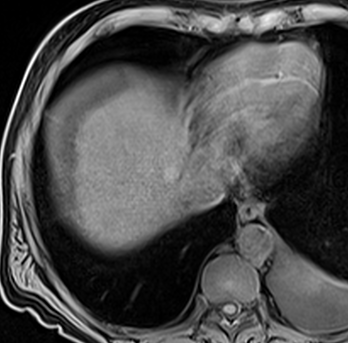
MRI of the liver with an extracellular gadolinium agent, eleven axial images at one level of the liver.
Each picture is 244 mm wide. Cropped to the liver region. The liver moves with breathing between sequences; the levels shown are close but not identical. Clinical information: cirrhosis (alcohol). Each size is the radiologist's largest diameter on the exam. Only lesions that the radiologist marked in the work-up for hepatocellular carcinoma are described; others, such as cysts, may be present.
1. Fat-suppressed T1 before contrast. A lesion of 16 mm in segment VIII is hyperintense on pre-contrast T1.
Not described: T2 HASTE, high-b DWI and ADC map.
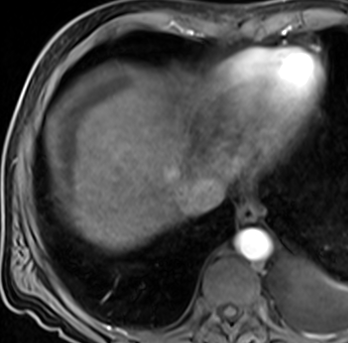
2. Arterial phase, first of three in one breath-hold.
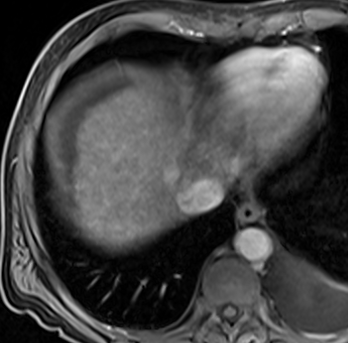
3. Second of three arterial acquisitions.
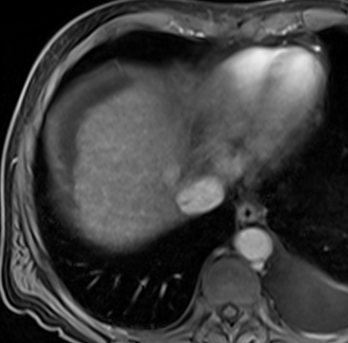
4. Third of three arterial acquisitions. The lesion is brighter than the liver in the arterial phase.
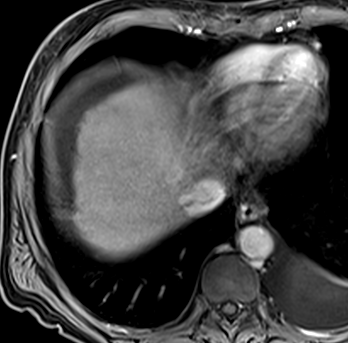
5. Portal venous phase T1 with fat suppression. The lesion is about isointense to the liver in the portal venous phase.
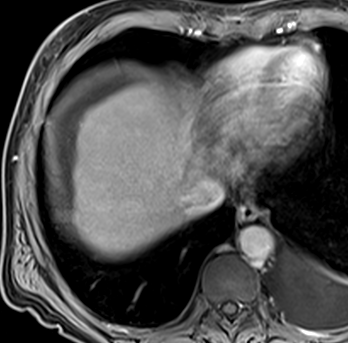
6. T1 fat-sat after contrast, delayed phase. The lesion has nearly the same signal as the liver in the delayed phase.
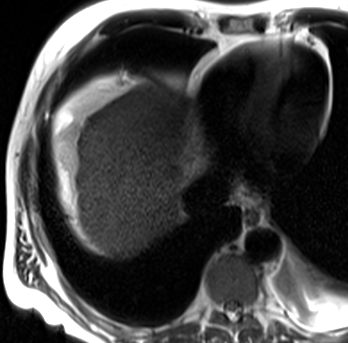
7. Single-shot T2 without fat suppression.
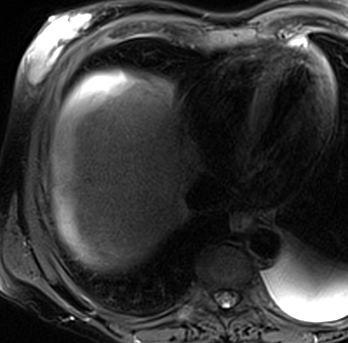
8. T2 with fat suppression. The lesion is not visible on T2.
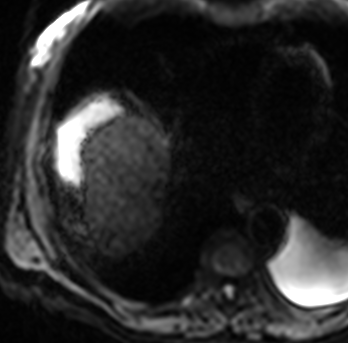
9. Diffusion-weighted, low b-value, b50.
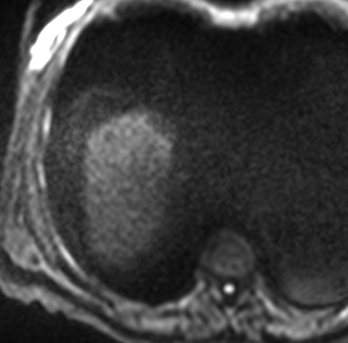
10. Diffusion-weighted, high b-value (b = 800).
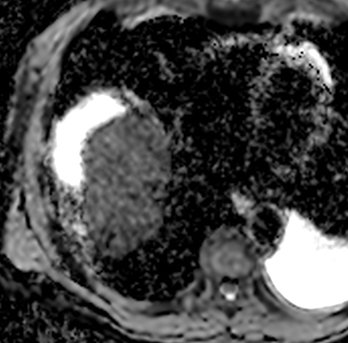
11. Apparent diffusion coefficient map.
Description: An enhancing capsule was recorded for this lesion. Washout was recorded for this lesion and is subtle at most on these images.
Conclusion: 16 mm segment VIII lesion. Major features: arterial phase hyperenhancement, washout and an enhancing capsule. LR-5, definitely HCC. HCC by imaging criteria.